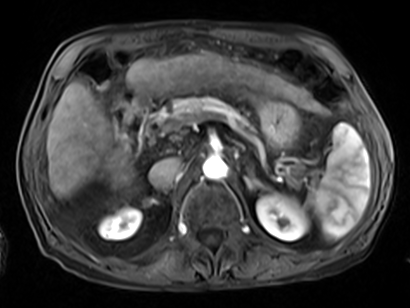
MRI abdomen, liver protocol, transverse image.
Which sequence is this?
T1 fat-sat after contrast, arterial phase.
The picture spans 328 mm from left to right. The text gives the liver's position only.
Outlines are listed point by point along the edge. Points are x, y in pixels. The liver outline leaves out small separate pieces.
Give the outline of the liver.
The outline of the liver runs through (74, 82) (81, 84) (93, 98) (98, 109) (108, 121) (111, 130) (111, 146) (120, 152) (124, 161) (135, 173) (134, 186) (126, 193) (123, 193) (112, 182) (102, 176) (96, 176) (86, 180) (71, 194) (66, 196) (58, 195) (53, 189) (50, 177) (51, 162) (49, 155) (49, 131) (56, 109) (62, 97) (68, 87). A separate part of the liver in this plane: (205, 56) (216, 57) (231, 64) (240, 64) (258, 70) (268, 76) (275, 77) (295, 90) (299, 90) (307, 94) (314, 102) (328, 110) (330, 114) (302, 108) (284, 97) (270, 95) (255, 89) (237, 85) (210, 87) (186, 92) (156, 95) (137, 91) (132, 88) (128, 81) (128, 72) (135, 64) (143, 60) (161, 63) (179, 58).